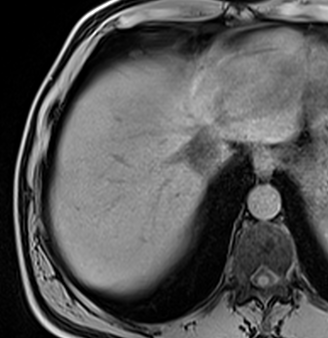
Liver MRI with gadolinium, one level of the liver on four sequences.
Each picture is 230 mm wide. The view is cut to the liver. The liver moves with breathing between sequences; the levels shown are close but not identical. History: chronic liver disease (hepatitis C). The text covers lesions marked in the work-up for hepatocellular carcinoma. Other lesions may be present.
Image 1 of 4: Pre-contrast T1 with fat suppression.
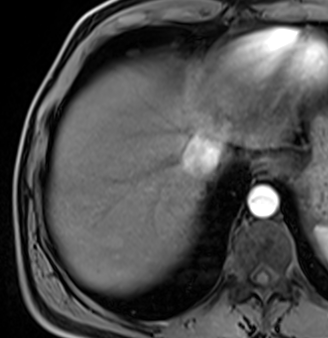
Image 2 of 4: Fat-suppressed T1, arterial phase.
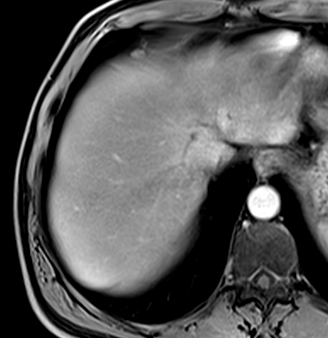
Image 3 of 4: T1 fat-sat after contrast, portal venous phase.
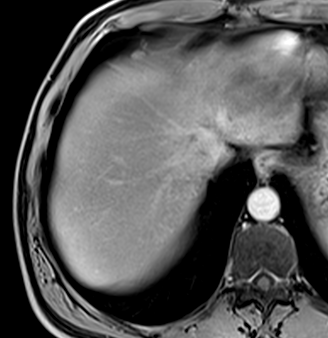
Image 4 of 4: T1 fat-sat after contrast, delayed phase.
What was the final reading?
No hepatocellular carcinoma was diagnosed in this patient.